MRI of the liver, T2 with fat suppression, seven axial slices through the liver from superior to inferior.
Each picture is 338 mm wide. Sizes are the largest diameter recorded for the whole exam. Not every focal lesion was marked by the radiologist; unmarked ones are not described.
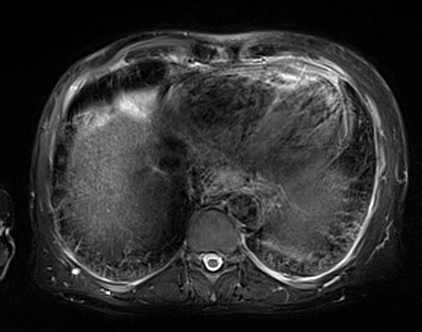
1.
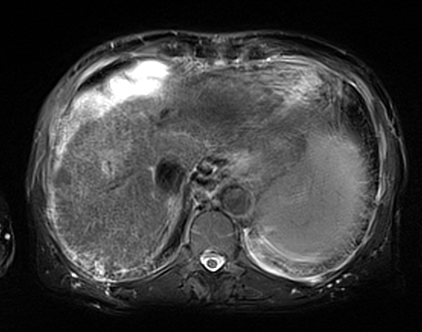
2.
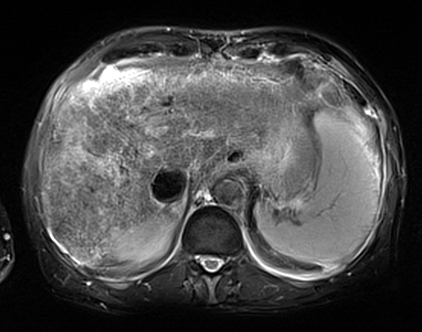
3.
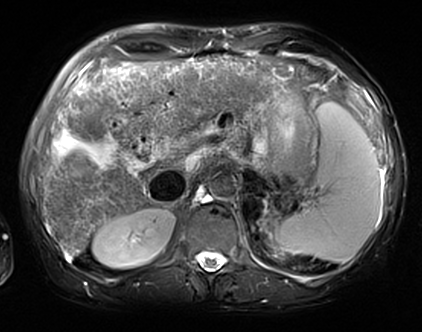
4.
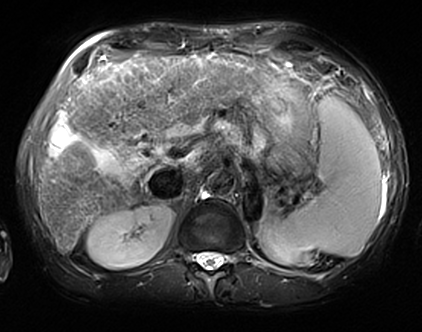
5. A 29 mm nodule in segment V is slightly brighter than the liver on T2.
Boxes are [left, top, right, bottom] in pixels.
Bounding box of the nodule: [63, 144, 94, 176].
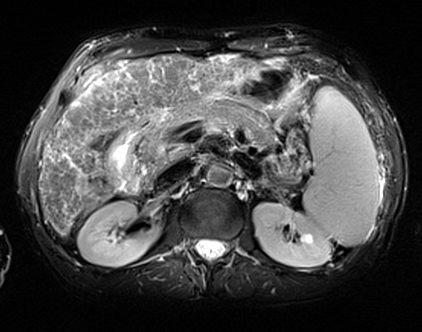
6.
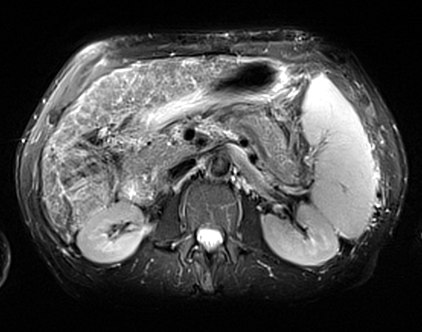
7.
One lesion marked on this exam: 29 mm segment V nodule, LR-5, biopsy-proven HCC. Single tumor, early stage by the Barcelona criteria. Known cirrhosis. Background liver as recorded for the exam: extensive cirrhotic distortion, a nodular contour and varices as a sign of portal hypertension.